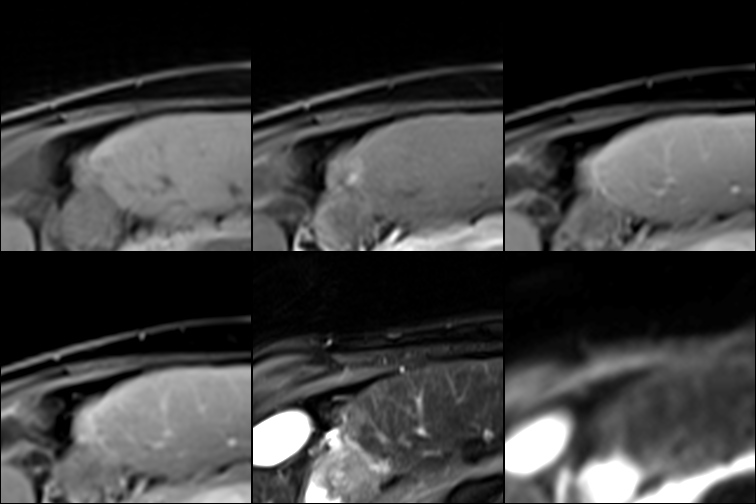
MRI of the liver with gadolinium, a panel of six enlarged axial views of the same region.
Top row, left to right: pre-contrast T1; arterial phase; portal venous phase. Bottom row: delayed phase; fat-suppressed T2; high-b DWI.
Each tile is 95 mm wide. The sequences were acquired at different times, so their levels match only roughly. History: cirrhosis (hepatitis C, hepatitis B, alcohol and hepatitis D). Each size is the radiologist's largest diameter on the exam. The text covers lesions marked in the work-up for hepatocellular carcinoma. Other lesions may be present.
Findings: There is a 12 mm segment III lesion. It is hypointense on pre-contrast T1. It shows arterial phase hyperenhancement. It is hyperintense on T2. It cannot be told from the liver in the portal venous phase, in the delayed phase or on high b-value diffusion.
Summary: Lesion of 12 mm in segment III. Major features: arterial phase hyperenhancement. LR-4, probably HCC. The major features alone give LR-3; ancillary features allow a step up to LR-4. The radiologist's working diagnosis was a dysplastic nodule. Also in view: a lesion of 26 mm in segment III (LR-5, biopsy-proven HCC).